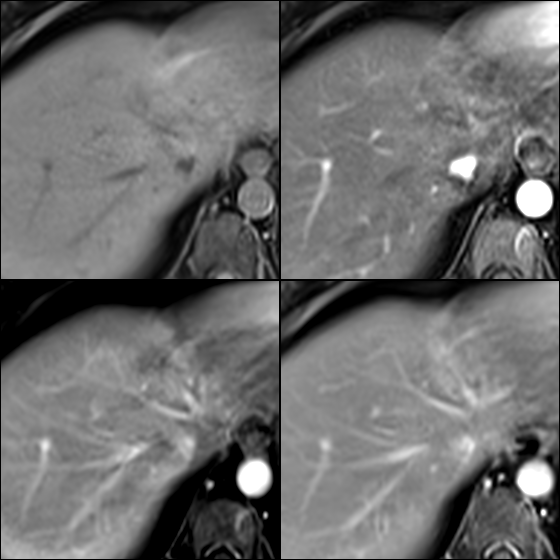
Liver MRI with gadolinium, a panel of four enlarged axial views of the same region.
Tiles from left to right. Upper row: pre-contrast T1; arterial phase. Lower row: portal venous phase; delayed phase.
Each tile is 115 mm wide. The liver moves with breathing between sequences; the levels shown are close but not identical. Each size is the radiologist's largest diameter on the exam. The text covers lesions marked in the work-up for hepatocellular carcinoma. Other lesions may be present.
Impression: No HCC was found on this exam. No cirrhosis was recorded.